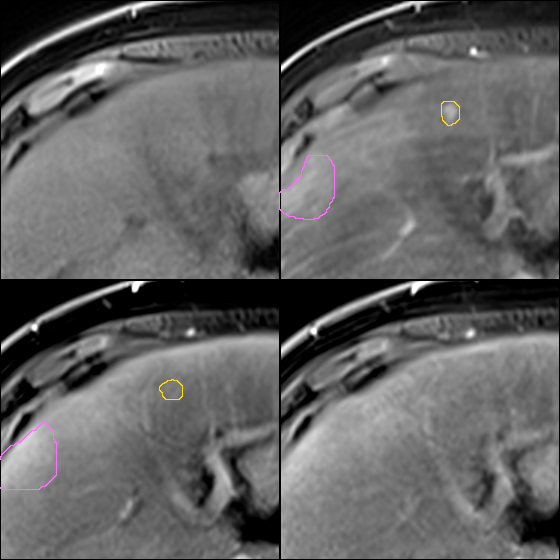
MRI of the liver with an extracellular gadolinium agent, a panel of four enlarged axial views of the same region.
Tiles from left to right. Upper row: pre-contrast T1; arterial phase. Lower row: portal venous phase; delayed phase.
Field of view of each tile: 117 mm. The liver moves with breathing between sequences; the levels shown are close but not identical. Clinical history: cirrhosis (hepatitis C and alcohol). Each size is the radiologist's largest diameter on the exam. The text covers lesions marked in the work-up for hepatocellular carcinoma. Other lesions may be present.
Reading: There is an observation of 9 mm in segment IV. It is hyperenhancing in the arterial phase. It is about isointense to the liver in the portal venous phase and shows no capsule. It has no correlate on pre-contrast T1 or in the delayed phase. Washout in the portal venous phase was recorded for this lesion and is subtle at most on these views.
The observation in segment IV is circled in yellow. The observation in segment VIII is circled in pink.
Summary: Observation of 9 mm in segment IV. LI-RADS LR-4. The radiologist's working diagnosis was a dysplastic nodule. Another marked finding is a 35 mm segment VIII observation (LR-5, biopsy-proven HCC).